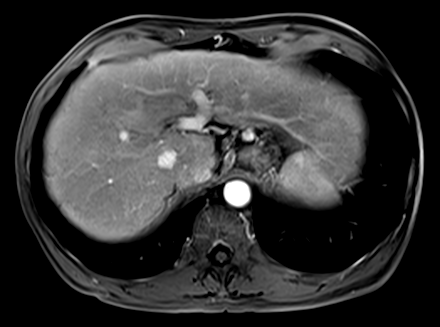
MRI of the liver, axial image.
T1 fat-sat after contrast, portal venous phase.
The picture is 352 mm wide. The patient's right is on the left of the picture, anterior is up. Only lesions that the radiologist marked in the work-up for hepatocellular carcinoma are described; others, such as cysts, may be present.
- Findings: There is a lesion of 17 mm in segment 1. It remains hyperintense to the liver in the portal venous phase without washout.
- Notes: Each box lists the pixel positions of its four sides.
- Position: Position of the lesion: left=195, top=166, right=210, bottom=182.